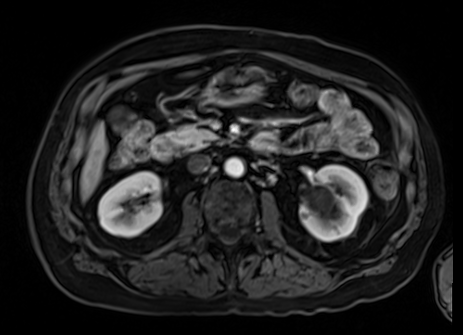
Hepatic MRI, transverse image.
T1 fat-sat after contrast, arterial phase.
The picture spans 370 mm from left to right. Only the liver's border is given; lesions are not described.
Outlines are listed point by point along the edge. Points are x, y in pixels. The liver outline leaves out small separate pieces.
Liver outline: 99,130 106,138 108,149 96,183 86,192 82,185 82,165 91,139.